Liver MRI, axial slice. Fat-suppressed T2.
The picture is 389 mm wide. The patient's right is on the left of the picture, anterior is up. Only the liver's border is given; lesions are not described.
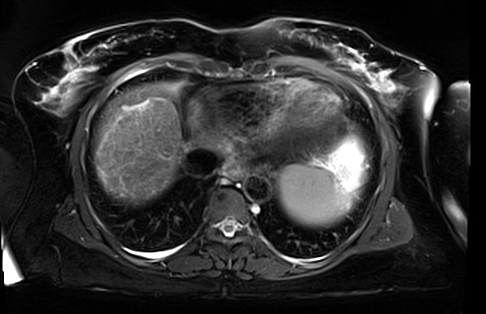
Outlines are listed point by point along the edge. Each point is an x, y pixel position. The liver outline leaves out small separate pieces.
The liver's border passes through 157,99 167,103 171,107 175,118 175,130 179,138 183,140 178,150 169,157 174,166 174,171 157,191 142,200 134,201 124,197 117,197 108,189 100,172 100,144 102,142 105,129 112,118 121,109 136,103.